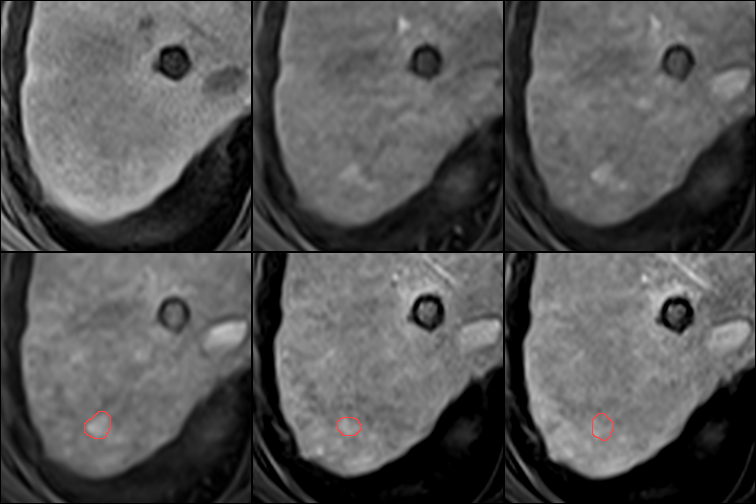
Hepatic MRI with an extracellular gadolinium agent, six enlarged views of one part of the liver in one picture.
Tiles from left to right. Upper row: pre-contrast T1; arterial phase, first of three in one breath-hold; second of three arterial acquisitions. Lower row: arterial phase, third of three in one breath-hold; portal venous phase; delayed phase.
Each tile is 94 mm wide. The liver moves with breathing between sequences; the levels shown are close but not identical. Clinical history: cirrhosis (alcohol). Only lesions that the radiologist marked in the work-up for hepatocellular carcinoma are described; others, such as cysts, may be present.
Findings: A 1.1 cm segment VIII nodule is seen. It shows arterial phase hyperenhancement. It stays brighter than the liver in the portal venous phase (no washout) and shows no capsule. It does not wash out in the delayed phase. It has no correlate on pre-contrast T1. It is small, is seen only after contrast and enhances in the arterial phase without washout, which fits nodule-like arterial phase hyperenhancement (NAPH).
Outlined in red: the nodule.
IMPRESSION: 1.1 cm segment VIII nodule. LI-RADS category LR-3 (intermediate probability of malignancy). Recorded as a presumed dysplastic nodule; not diagnosed as HCC.